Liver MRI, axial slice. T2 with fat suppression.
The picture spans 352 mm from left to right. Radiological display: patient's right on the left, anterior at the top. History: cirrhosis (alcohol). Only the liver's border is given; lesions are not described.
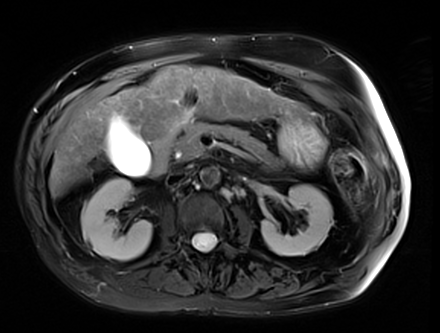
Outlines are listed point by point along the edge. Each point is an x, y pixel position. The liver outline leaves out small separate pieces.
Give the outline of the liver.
The outline of the liver runs through 170,64 184,64 187,66 201,67 203,69 214,69 234,75 268,93 303,106 310,110 310,112 302,117 251,118 218,118 212,115 196,114 195,105 200,97 200,92 196,86 190,83 184,89 177,102 180,107 185,107 184,113 176,124 161,138 155,141 145,141 133,130 127,120 118,112 108,121 108,128 106,130 106,147 95,153 88,160 83,170 63,190 54,194 52,192 52,170 57,156 57,148 68,131 84,115 102,102 121,93 130,92 147,86 163,68.